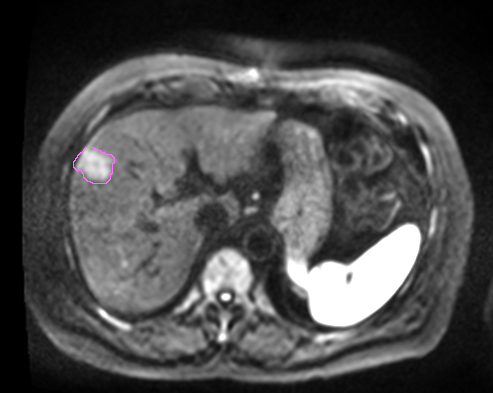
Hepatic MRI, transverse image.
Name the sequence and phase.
Diffusion-weighted, high b-value (b = 800 s/mm²).
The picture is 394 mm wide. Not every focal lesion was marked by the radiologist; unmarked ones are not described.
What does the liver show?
This image shows a 35 mm segment 8 mass. It has high signal on high b-value diffusion.
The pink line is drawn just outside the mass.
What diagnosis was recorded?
On the whole exam it was read as LR-5, definitely HCC. Biopsy showed well differentiated hepatocellular carcinoma.